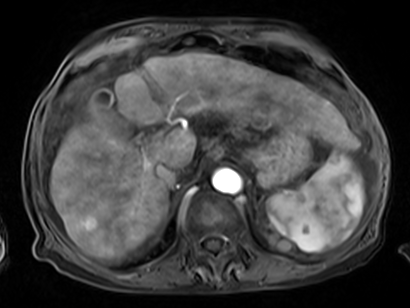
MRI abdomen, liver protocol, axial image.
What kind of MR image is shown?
Fat-suppressed T1, arterial phase.
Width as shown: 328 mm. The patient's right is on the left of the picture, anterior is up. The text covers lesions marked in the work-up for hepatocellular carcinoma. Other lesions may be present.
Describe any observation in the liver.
There is a 1.3 cm observation in segment 7. It shows arterial phase hyperenhancement.
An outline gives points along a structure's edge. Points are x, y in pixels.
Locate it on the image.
The outline of the observation runs through 90,216 92,216 97,221 97,225 96,227 88,229 86,223.
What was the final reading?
Reading of the full exam: LI-RADS category LR-5 (definitely HCC). Biopsy showed moderately differentiated hepatocellular carcinoma.